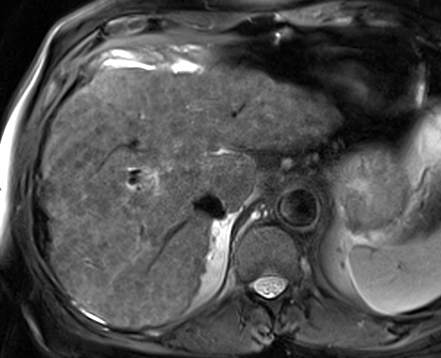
MRI of the liver with extracellular contrast, eight axial images at one level of the liver.
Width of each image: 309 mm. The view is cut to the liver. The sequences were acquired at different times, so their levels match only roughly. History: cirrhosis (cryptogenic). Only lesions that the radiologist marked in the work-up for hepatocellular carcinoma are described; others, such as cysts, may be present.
Image 1: T2 fat-sat. The 1.0 cm segment 2 lesion has no correlate on T2.
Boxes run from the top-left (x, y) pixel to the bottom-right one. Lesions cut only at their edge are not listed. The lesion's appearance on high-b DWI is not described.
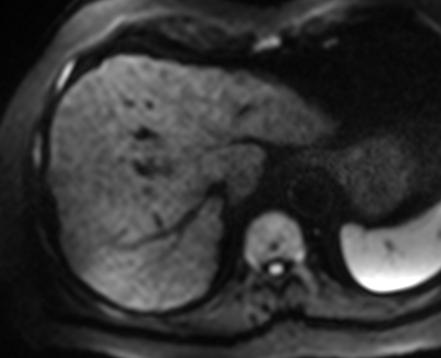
Image 2: Diffusion-weighted, high b-value (b = 800 s/mm²).
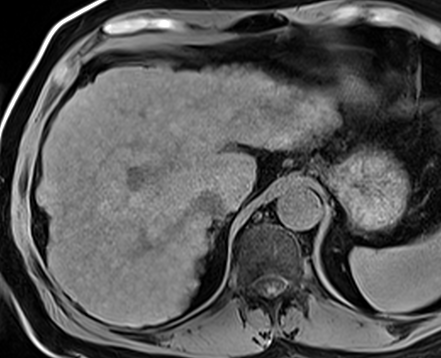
Image 3: Pre-contrast T1 with fat suppression. The lesion is not visible on pre-contrast T1.
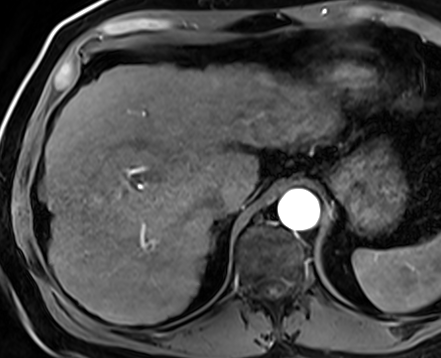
Image 4: First of three arterial acquisitions.
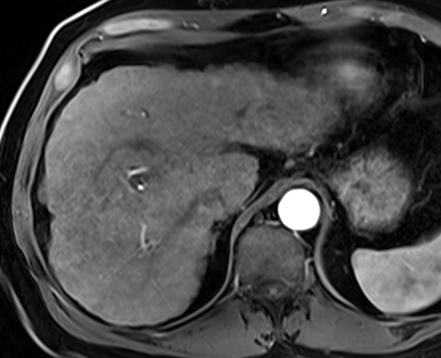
Image 5: Arterial phase, second of three in one breath-hold.
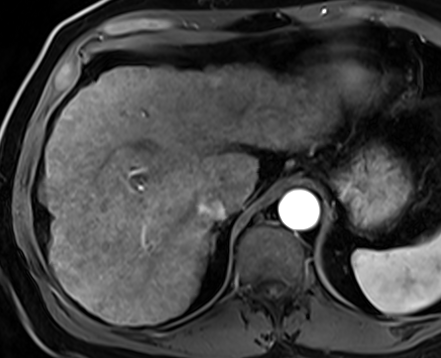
Image 6: Third of three arterial acquisitions. The lesion enhances more than the liver in the arterial phase. Position of the lesion: (210, 77) to (220, 86).
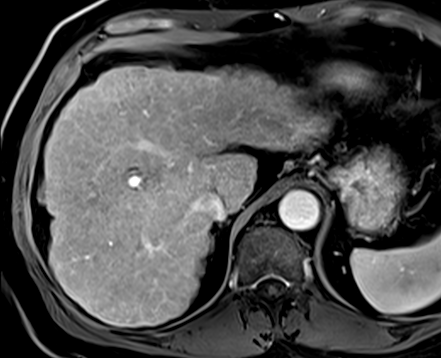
Image 7: Portal venous phase T1 with fat suppression. The lesion is not visible in the portal venous phase.
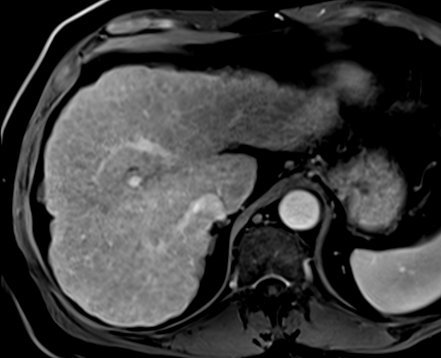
Image 8: T1 fat-sat after contrast, delayed phase. The lesion is not visible in the delayed phase.
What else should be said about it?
Seen only after contrast and without washout or capsule, it fits nodule-like arterial phase hyperenhancement (NAPH).
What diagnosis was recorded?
Lesion of 1.0 cm in segment 2. Major features: arterial phase hyperenhancement. LI-RADS LR-3. The radiologist's working diagnosis was a dysplastic nodule.